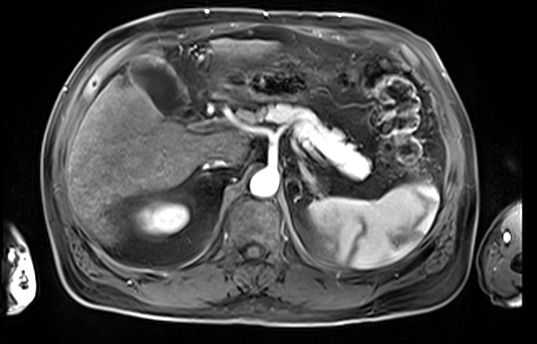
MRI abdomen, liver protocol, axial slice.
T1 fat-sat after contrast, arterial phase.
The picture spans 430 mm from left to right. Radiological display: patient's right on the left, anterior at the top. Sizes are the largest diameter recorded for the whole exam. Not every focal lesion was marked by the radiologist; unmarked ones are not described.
{"findings": "A 34 mm segment V lesion is seen. It has nearly the same signal as the liver in the arterial phase. Arterial phase hyperenhancement was recorded for this lesion but is not obvious on this image.",
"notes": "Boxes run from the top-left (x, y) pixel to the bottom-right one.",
"position": "Position of the lesion: (126, 146) to (163, 182).", "impression": "With all sequences, the radiologist's category is LI-RADS category LR-5 (definitely HCC). Tissue diagnosis: well differentiated HCC."}